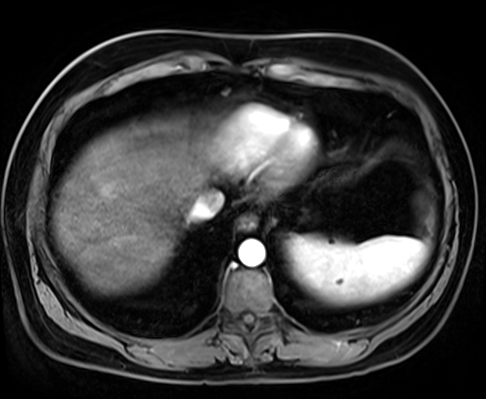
MRI of the liver, axial slice.
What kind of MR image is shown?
Fat-suppressed T1, arterial phase.
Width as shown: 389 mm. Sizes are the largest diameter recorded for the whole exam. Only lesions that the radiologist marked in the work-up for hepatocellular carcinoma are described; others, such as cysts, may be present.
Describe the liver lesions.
A 1.4 cm segment 8 nodule is seen. It is hyperenhancing in the arterial phase.
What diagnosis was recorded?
On the whole exam it was read as LR-4, probably HCC. The radiologist's working diagnosis was a dysplastic nodule.